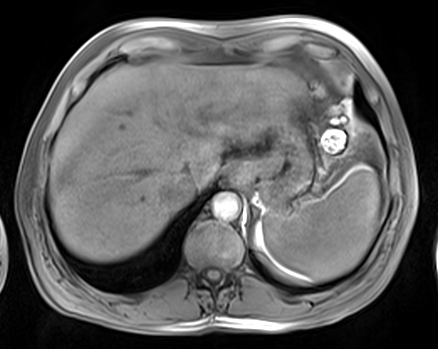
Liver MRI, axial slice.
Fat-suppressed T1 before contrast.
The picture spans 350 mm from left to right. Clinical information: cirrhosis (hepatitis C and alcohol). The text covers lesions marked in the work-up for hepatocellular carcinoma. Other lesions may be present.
- Findings: There is an observation of 32 mm in segment 7. It is hypointense on pre-contrast T1.